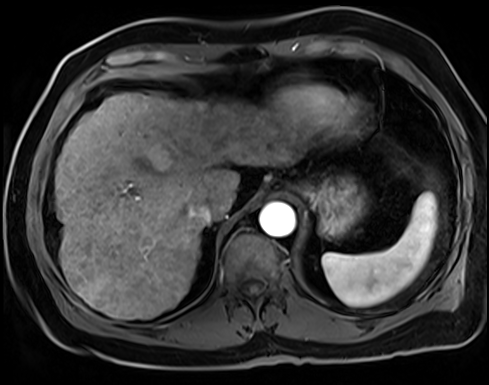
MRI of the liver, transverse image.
Fat-suppressed T1, arterial phase.
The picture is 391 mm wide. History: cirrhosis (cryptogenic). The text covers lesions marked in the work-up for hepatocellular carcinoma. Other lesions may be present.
Findings: A 31 mm mass in segment 4 is seen. It shows arterial phase hyperenhancement. 10 mm nodule in segment 2. It enhances more than the liver in the arterial phase.
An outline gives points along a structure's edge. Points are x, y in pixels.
Outline of the mass in segment 4: 161,142 166,142 177,151 179,156 179,164 178,167 173,171 160,172 154,169 151,165 148,153 150,149. The outline of the nodule in segment 2 runs through 197,103 206,103 206,109 204,111 200,111.
Summary: Whole exam. The mass in segment 4: LR-5, HCC by imaging. The nodule in segment 2: LR-3, presumed dysplastic nodule.